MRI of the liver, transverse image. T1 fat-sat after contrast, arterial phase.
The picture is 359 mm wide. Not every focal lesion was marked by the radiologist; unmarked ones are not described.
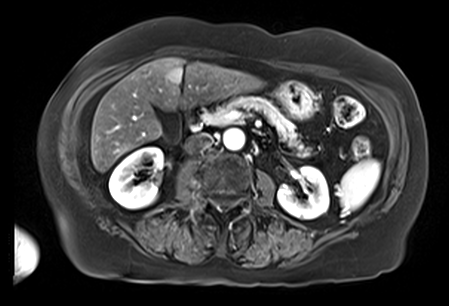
Reading: This image shows a nodule of 14 mm in segment IV. It is hyperenhancing in the arterial phase.
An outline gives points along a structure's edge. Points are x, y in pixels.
Outline of the nodule: 175,68 181,69 181,77 178,83 173,82 169,77 169,72.
Conclusion: On the whole exam it was read as LI-RADS category LR-5 (definitely HCC). Biopsy showed well differentiated hepatocellular carcinoma.